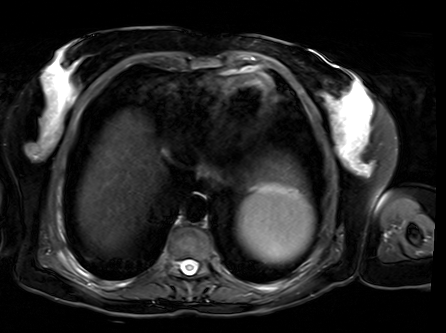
Hepatic MRI, fat-suppressed T2, series of seven axial images through the liver, cranial to caudal.
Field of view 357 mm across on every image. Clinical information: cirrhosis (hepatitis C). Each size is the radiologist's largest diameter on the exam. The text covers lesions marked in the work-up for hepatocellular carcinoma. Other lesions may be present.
Image 1
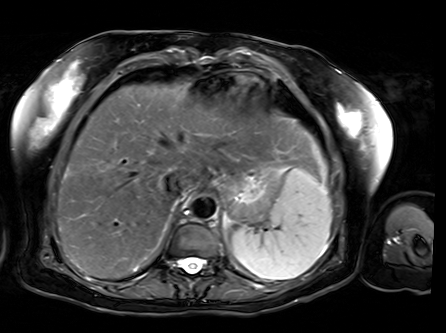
Image 2: A 12 mm segment 8 lesion is mildly hyperintense on T2.
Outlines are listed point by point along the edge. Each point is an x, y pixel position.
Outline of the lesion: (102, 160) (109, 164) (109, 168) (106, 171) (101, 171) (97, 167) (98, 163).
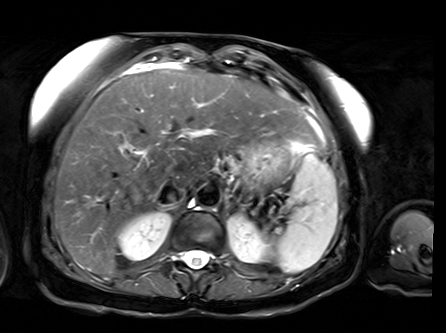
Image 3
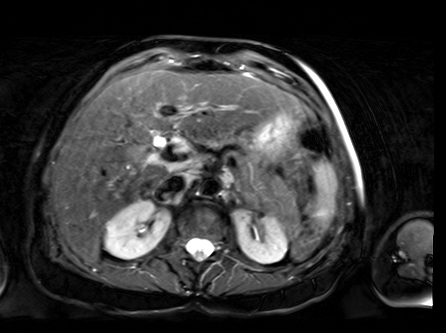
Image 4
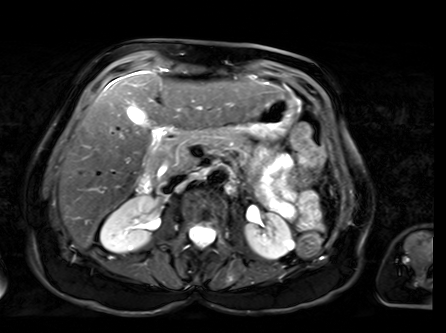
Image 5
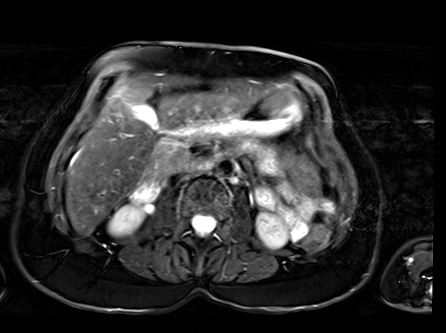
Image 6
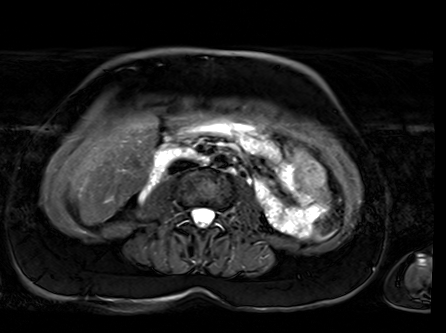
Image 7
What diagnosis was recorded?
One lesion marked on this exam: 12 mm lesion in segment 8, LR-4, biopsy-proven HCC. Single tumor, very early stage by the Barcelona criteria. Background liver as recorded for the exam: mild cirrhotic distortion and varices as a sign of portal hypertension.